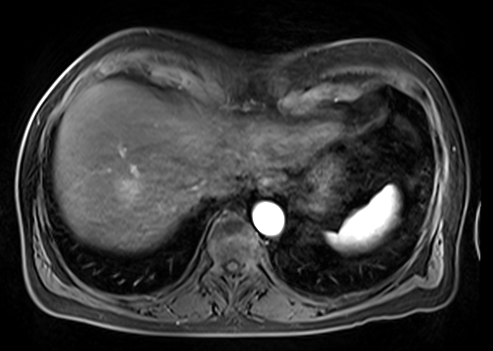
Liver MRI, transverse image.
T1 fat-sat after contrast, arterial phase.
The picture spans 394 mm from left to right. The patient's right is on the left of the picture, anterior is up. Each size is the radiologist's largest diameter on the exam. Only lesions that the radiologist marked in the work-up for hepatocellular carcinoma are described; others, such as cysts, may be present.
- Findings: There is a 3.0 cm observation in segment VII. It is hyperenhancing in the arterial phase. This slice passes off its center.
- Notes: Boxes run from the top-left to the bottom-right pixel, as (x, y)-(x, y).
- Position: The observation lies within (118, 182)-(141, 198).